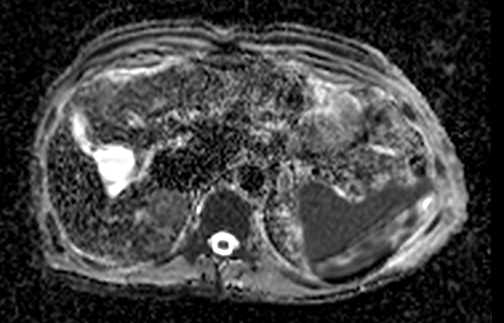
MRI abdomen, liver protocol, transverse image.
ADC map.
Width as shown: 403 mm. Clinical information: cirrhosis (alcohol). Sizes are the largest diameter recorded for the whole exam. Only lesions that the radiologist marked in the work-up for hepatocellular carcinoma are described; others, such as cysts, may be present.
Findings: A mass of 35 mm in segment 7 is seen. It is bright on the ADC map.
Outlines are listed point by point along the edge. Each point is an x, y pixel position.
The outline of the mass runs through 155,191 169,191 179,196 185,202 185,211 183,212 180,221 174,224 165,224 154,215 154,212 152,211 152,194.
Summary: With all sequences, the radiologist's category is LR-5, definitely HCC. Biopsy showed well differentiated hepatocellular carcinoma.